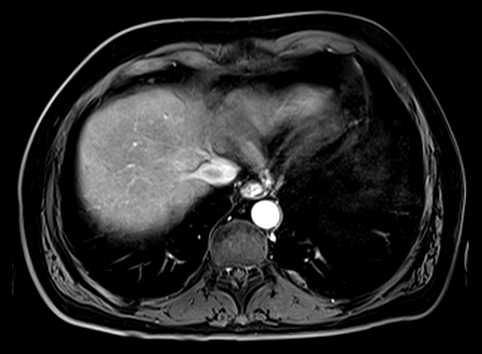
Liver MRI, transverse image.
Portal venous phase T1 with fat suppression.
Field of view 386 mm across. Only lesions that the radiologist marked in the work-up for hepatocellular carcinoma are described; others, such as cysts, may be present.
Reading: There is a nodule of 12 mm in segment 4. It has nearly the same signal as the liver in the portal venous phase. The radiologist also recorded an enhancing capsule in the portal venous phase. Washout in the portal venous phase was recorded for this lesion and is subtle at most on this image.
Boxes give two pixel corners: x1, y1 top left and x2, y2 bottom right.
Bounding box of the nodule: x1=172 y1=112 x2=181 y2=123.
Conclusion: Reading of the full exam: LR-5, definitely HCC. HCC by imaging criteria.